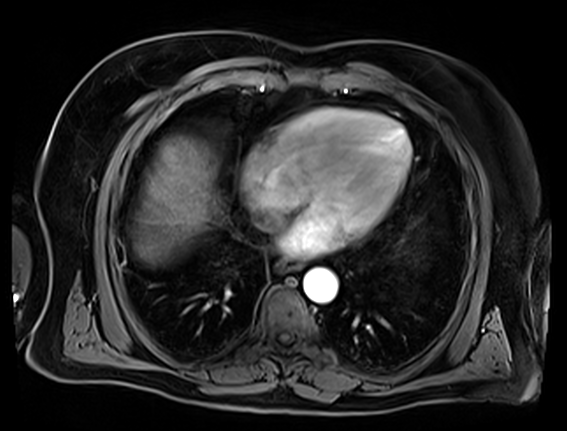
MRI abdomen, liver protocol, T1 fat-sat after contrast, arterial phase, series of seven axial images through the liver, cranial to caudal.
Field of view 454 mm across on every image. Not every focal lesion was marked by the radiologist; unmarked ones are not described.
Image 1 of 7
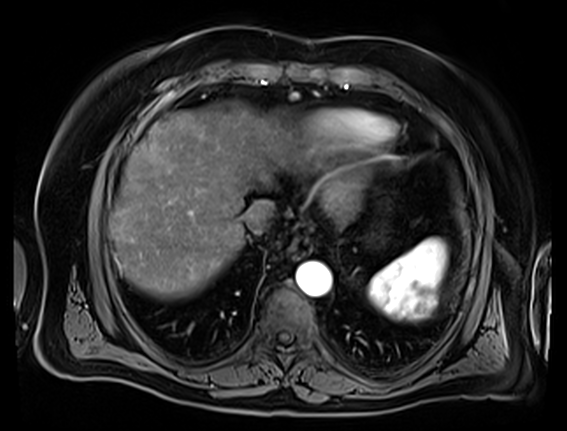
Image 2 of 7
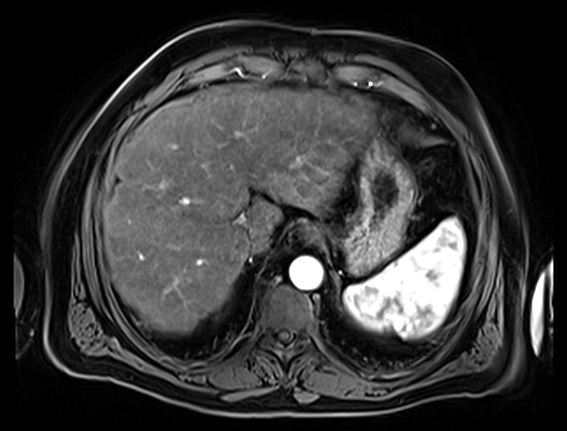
Image 3 of 7
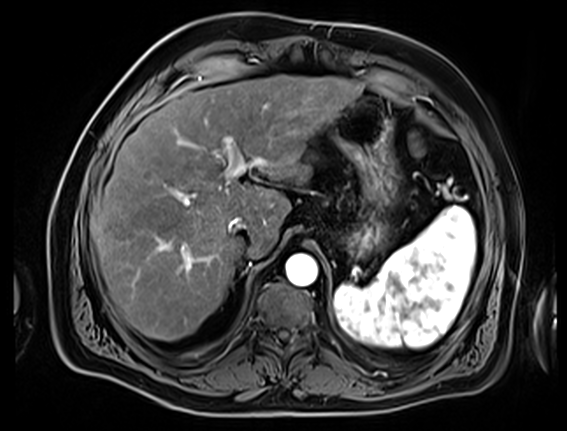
Image 4 of 7
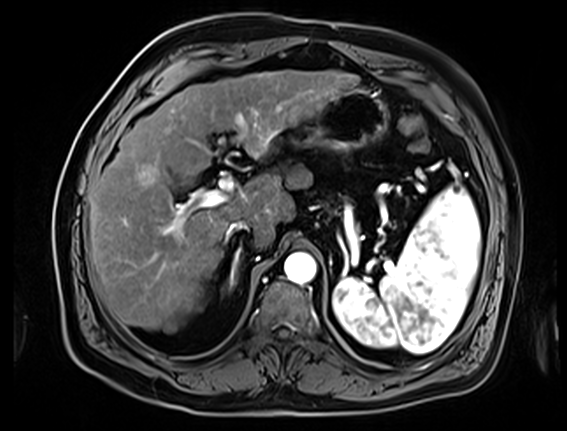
Image 5 of 7: A 48 mm segment V mass is hyperenhancing in the arterial phase.
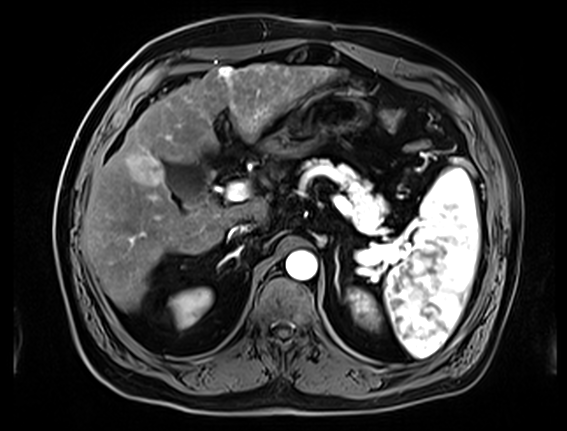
Image 6 of 7: The mass is seen again.
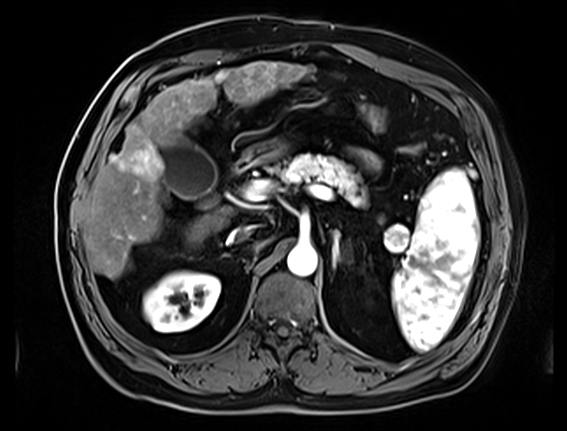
Image 7 of 7: The mass is seen again.
Impression: One lesion marked on this exam: mass of 48 mm in segment V, LR-5, biopsy-proven HCC. Recorded pattern: single tumor; Barcelona criteria: early stage. The liver is cirrhotic. Background liver as recorded for the exam: extensive cirrhotic distortion, a nodular contour and varices as a sign of portal hypertension.